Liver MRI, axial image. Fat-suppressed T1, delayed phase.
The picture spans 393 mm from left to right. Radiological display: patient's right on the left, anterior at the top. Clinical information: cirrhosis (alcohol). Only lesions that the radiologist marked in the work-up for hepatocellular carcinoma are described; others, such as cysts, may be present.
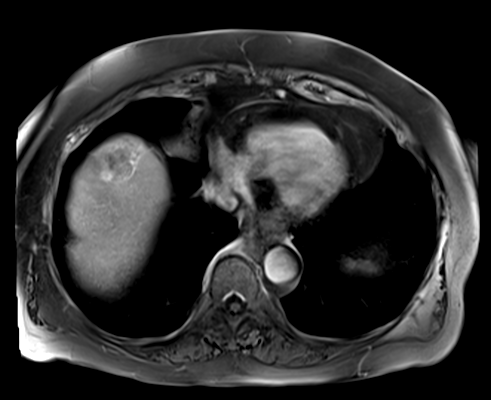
A 57 mm segment VIII lesion is seen. It washes out in the delayed phase. An enhancing capsule in the delayed phase was recorded for this lesion.
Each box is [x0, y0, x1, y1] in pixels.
Bounding box of the lesion: [84, 136, 143, 181].